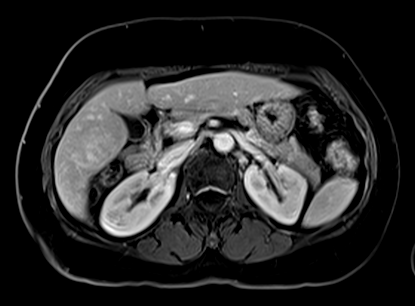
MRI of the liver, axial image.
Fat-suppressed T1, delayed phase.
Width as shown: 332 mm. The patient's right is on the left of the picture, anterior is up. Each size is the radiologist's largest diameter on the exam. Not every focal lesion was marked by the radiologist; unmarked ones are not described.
{"findings": "4.7 cm lesion in segment V. It has nearly the same signal as the liver in the delayed phase. It is cut away from its widest part here. The radiologist also recorded an enhancing capsule in the delayed phase. Washout in the delayed phase was recorded for this lesion and is subtle at most on this image."}